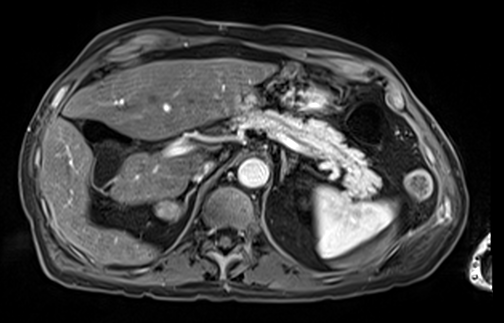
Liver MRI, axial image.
Arterial phase T1 with fat suppression.
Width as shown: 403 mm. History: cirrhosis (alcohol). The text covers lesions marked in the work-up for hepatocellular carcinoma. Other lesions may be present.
35 mm observation in segment 7. It shows arterial phase hyperenhancement. This slice passes off its center.
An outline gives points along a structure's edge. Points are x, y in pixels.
The outline of the observation runs through 162,198 172,199 179,204 176,214 172,219 159,219 156,209 159,201. With all sequences, the radiologist's category is LR-5, definitely HCC. Biopsy showed well differentiated hepatocellular carcinoma.